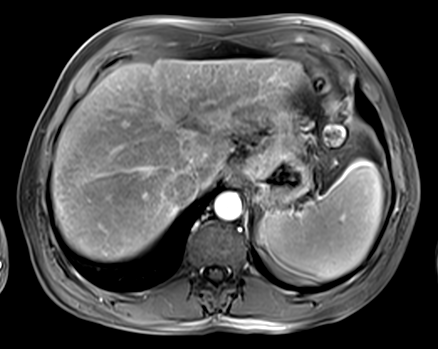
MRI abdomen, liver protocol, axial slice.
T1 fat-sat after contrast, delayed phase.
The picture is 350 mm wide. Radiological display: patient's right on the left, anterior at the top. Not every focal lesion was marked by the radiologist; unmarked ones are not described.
{"findings": "32 mm segment VII mass. It is partly darker than the liver in the delayed phase (subtle washout) and is bordered by an enhancing capsule.",
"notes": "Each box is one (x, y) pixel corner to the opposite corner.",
"position": "Bounding box of the mass: (163, 173) to (199, 205)."}